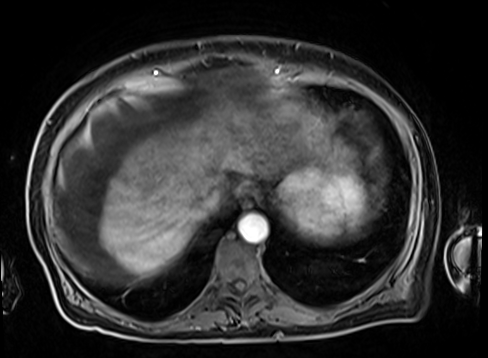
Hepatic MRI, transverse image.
T1 fat-sat after contrast, arterial phase.
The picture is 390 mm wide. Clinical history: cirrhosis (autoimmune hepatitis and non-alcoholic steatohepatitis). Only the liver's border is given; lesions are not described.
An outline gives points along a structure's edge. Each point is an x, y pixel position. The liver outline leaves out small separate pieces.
The liver's border passes through (230, 108) (246, 110) (251, 115) (274, 126) (289, 128) (299, 133) (309, 135) (286, 142) (276, 148) (273, 151) (268, 170) (257, 173) (252, 177) (243, 180) (205, 219) (204, 223) (196, 233) (178, 247) (163, 267) (157, 271) (148, 273) (141, 273) (132, 270) (109, 247) (103, 235) (104, 196) (106, 185) (121, 155) (127, 149) (155, 133) (163, 130) (169, 130) (188, 121).